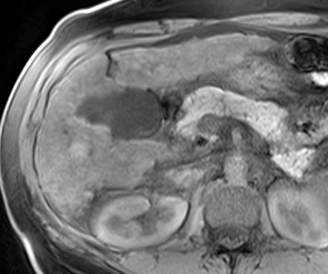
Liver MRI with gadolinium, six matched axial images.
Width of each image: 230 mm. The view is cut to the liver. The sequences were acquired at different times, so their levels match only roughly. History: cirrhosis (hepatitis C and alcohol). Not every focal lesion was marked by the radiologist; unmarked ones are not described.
Image 1 of 6: Fat-suppressed T1 before contrast. An observation of 16 mm in segment 5 is hyperintense on pre-contrast T1.
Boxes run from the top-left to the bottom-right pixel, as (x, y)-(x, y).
Bounding box of the observation: (71, 144)-(86, 161).
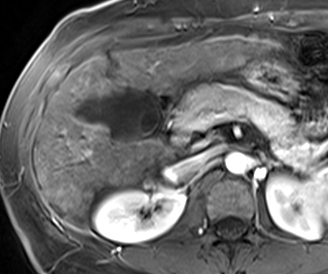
Image 2 of 6: Arterial phase T1 with fat suppression. The observation is brighter than the liver in the arterial phase. The observation lies within (74, 144)-(88, 158).
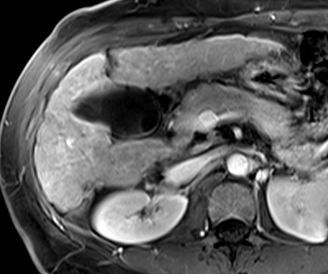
Image 3 of 6: T1 fat-sat after contrast, portal venous phase. The observation cannot be told from the liver in the portal venous phase.
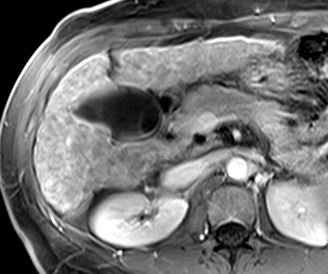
Image 4 of 6: Delayed phase T1 with fat suppression. The observation is not visible in the delayed phase.
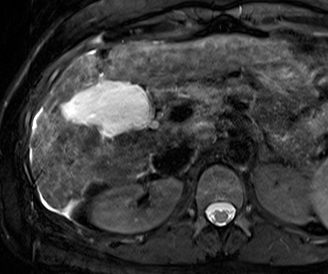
Image 5 of 6: T2 with fat suppression. The observation has no correlate on T2.
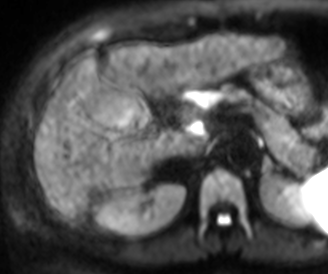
Image 6 of 6: Diffusion-weighted, high b-value (b = 600 s/mm²). The observation has no correlate on high b-value diffusion.
Major features: arterial phase hyperenhancement. LR-3, intermediate probability of malignancy. Recorded as a presumed dysplastic nodule; not diagnosed as HCC.